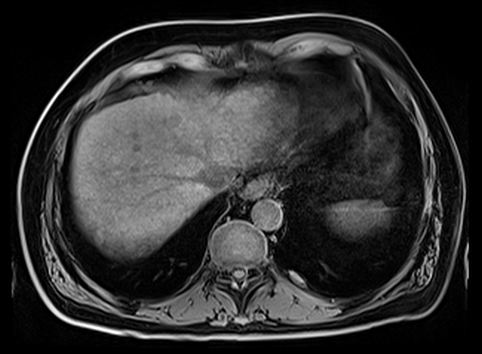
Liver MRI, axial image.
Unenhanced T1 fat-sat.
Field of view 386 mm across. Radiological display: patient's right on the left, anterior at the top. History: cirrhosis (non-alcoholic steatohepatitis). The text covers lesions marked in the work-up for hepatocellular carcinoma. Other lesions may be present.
Description: A 9 mm segment 8 observation is seen. It is mildly hyperintense on pre-contrast T1. This slice passes off its center. This image shows a 12 mm segment 4 observation. It is darker than the liver on pre-contrast T1.
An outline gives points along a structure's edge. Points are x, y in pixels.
The outline of the observation in segment 8 runs through (114, 157) (119, 157) (118, 163) (114, 162). Outline of the observation in segment 4: (174, 114) (178, 114) (180, 116) (181, 122) (175, 128) (172, 128) (168, 125) (168, 120) (169, 117).
Impression: Whole exam. The observation in segment 8: LR-3, presumed dysplastic nodule. The observation in segment 4: LR-5, HCC by imaging.